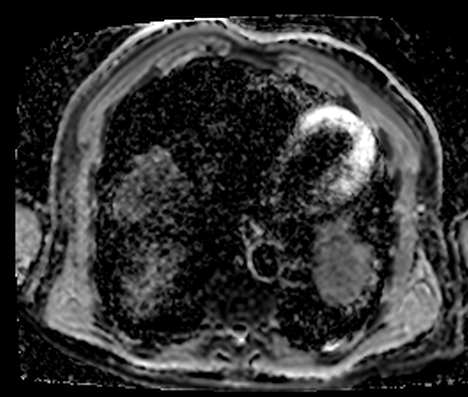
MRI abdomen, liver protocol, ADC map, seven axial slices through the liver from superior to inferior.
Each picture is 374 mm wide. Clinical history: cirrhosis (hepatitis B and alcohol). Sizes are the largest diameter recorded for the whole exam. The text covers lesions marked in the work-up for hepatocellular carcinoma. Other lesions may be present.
1.
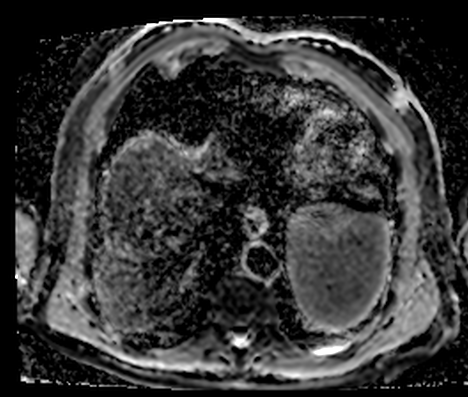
2.
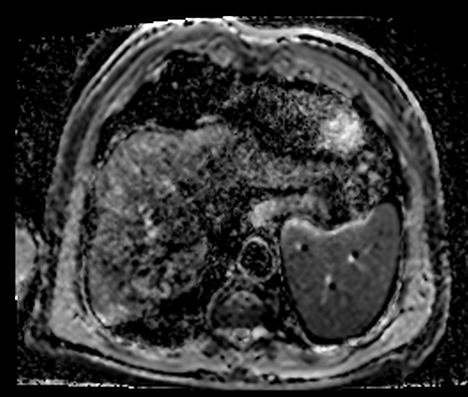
3.
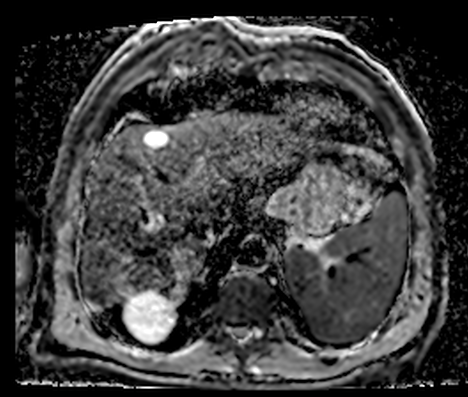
4.
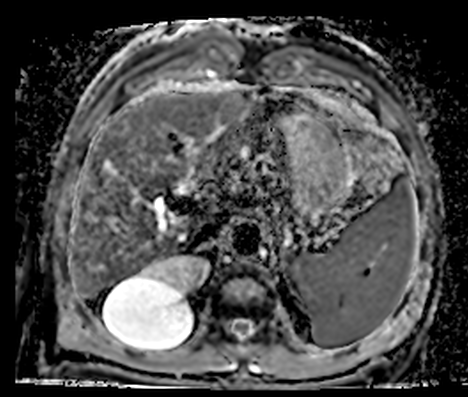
5.
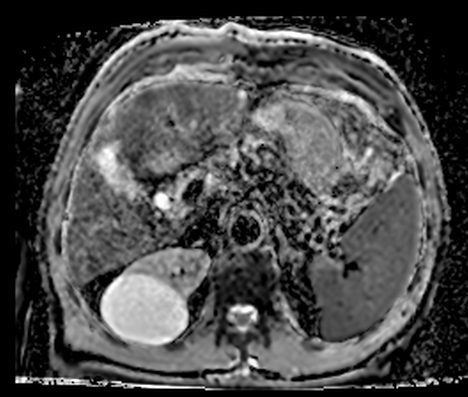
6.
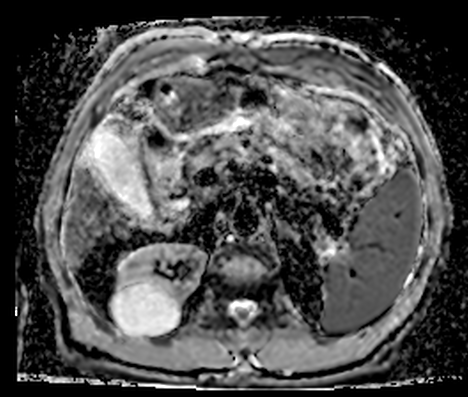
7.
- Impression: This patient had no HCC.